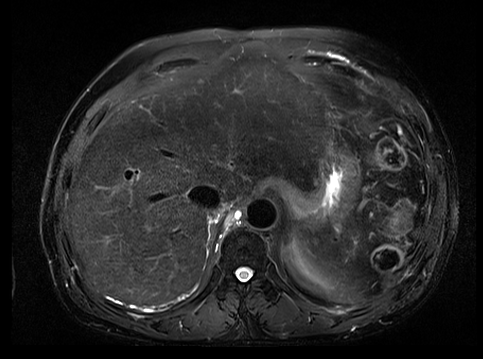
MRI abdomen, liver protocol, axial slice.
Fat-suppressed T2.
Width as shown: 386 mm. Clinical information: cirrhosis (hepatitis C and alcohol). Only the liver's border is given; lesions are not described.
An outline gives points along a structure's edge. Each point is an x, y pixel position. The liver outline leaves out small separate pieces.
The liver's border passes through 257,63 269,63 295,72 299,80 313,94 324,101 321,110 321,117 326,128 322,140 322,146 316,156 315,169 310,184 305,186 288,173 281,170 268,169 260,171 249,178 237,191 225,196 214,180 206,178 195,181 188,186 186,196 190,203 206,208 206,226 203,239 202,259 197,274 193,280 174,294 152,301 109,292 93,283 84,267 73,230 73,197 78,182 79,172 86,157 105,134 112,122 122,109 136,96 151,87 193,75 201,75 204,73 222,70 234,65.